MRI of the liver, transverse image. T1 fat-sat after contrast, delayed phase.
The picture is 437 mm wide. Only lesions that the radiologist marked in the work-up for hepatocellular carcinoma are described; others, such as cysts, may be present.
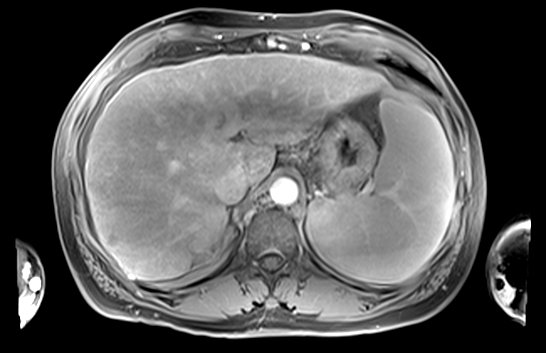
There is a lesion of 13 mm in segment VII. It washes out in the delayed phase and has an enhancing capsule.
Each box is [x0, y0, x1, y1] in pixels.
Position of the lesion: [106, 235, 118, 246]. Reading of the full exam: LI-RADS LR-5. Diagnosed as hepatocellular carcinoma on imaging.